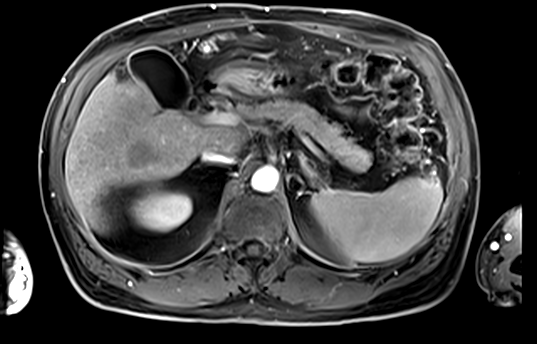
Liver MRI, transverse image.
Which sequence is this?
T1 fat-sat after contrast, delayed phase.
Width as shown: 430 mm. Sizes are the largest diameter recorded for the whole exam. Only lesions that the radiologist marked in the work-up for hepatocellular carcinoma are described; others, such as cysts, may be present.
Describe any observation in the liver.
There is a lesion of 34 mm in segment V. It shows washout in the delayed phase. An enhancing capsule in the delayed phase was recorded for this lesion.
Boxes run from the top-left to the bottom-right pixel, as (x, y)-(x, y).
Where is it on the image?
Bounding box of the lesion: (124, 139)-(163, 170).
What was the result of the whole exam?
Reading of the full exam: LI-RADS LR-5. Biopsy: well differentiated hepatocellular carcinoma.